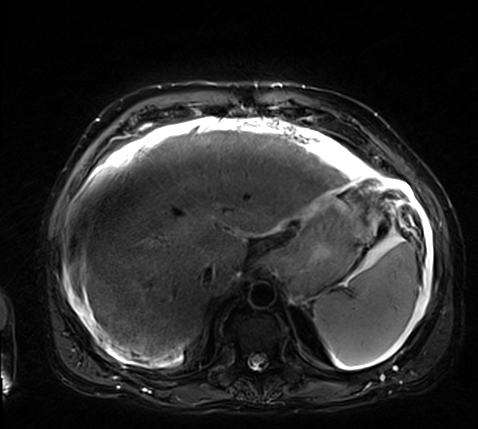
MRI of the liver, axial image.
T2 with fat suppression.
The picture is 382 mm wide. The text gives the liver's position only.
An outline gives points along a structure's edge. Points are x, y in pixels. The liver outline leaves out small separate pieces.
The outline of the liver runs through 198,136 250,137 253,139 269,141 281,147 291,148 310,156 325,164 332,170 340,173 342,175 342,183 331,185 312,194 301,204 279,216 273,224 263,229 238,229 236,227 216,222 214,224 214,228 219,233 233,237 236,241 242,244 245,249 231,272 226,287 222,291 212,294 206,299 198,316 197,322 192,328 192,332 186,341 170,351 158,354 156,352 137,349 125,343 99,314 99,309 93,297 90,281 88,279 88,253 99,218 113,196 132,177 138,168 151,155 165,145.